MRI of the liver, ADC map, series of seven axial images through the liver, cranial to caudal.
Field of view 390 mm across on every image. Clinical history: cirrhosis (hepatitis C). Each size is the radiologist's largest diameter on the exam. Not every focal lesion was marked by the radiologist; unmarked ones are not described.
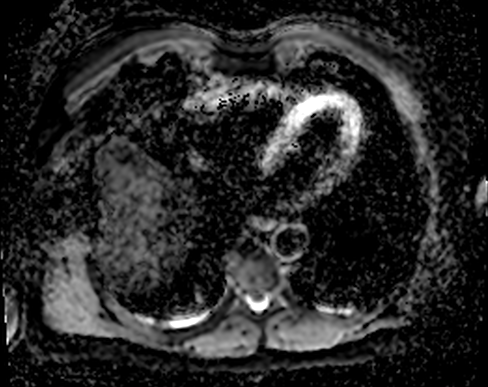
(1/7)
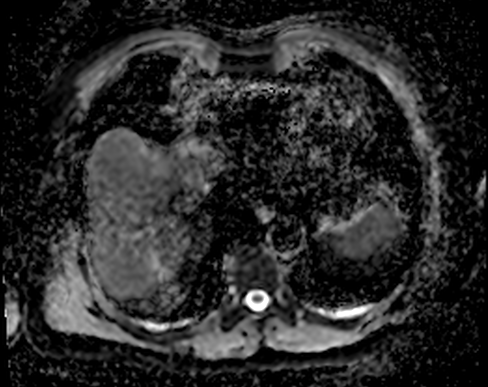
(2/7) A 70 mm segment 8 mass can be seen on the ADC map.
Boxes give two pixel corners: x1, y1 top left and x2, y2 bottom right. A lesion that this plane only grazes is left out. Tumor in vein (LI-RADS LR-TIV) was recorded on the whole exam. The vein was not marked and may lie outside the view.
Bounding box of the mass: x1=94 y1=136 x2=164 y2=200.
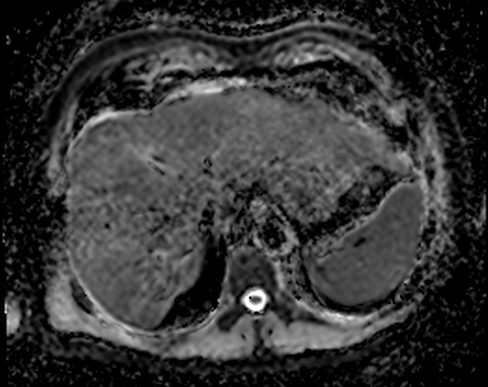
(3/7) The mass is seen again. The mass lies within x1=115 y1=155 x2=164 y2=202.
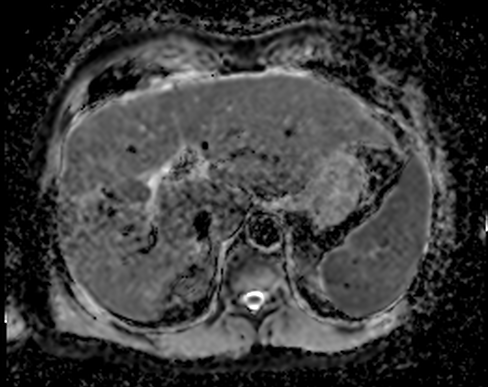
(4/7)
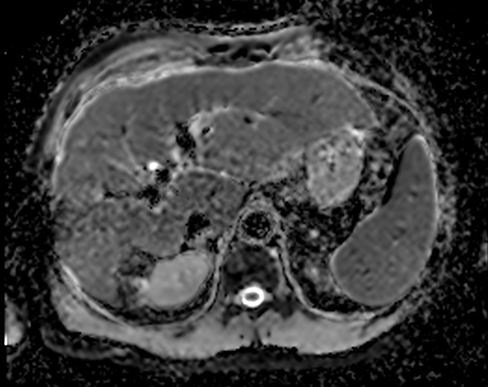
(5/7)
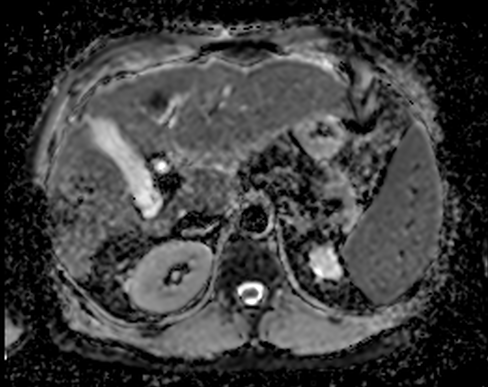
(6/7)
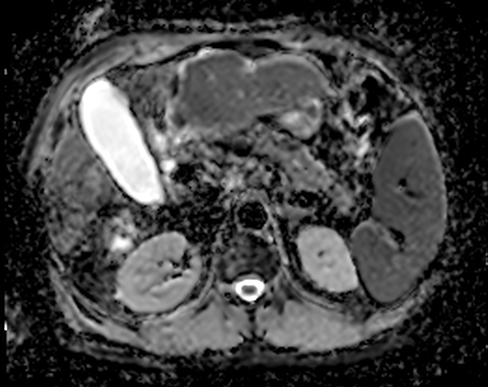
(7/7)
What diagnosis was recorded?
Marked on the whole exam (one): mass of 70 mm in segment 8, recorded as HCC. Recorded pattern: infiltrative tumor; Barcelona criteria: beyond early stage. The radiologist recorded moderate cirrhotic distortion.